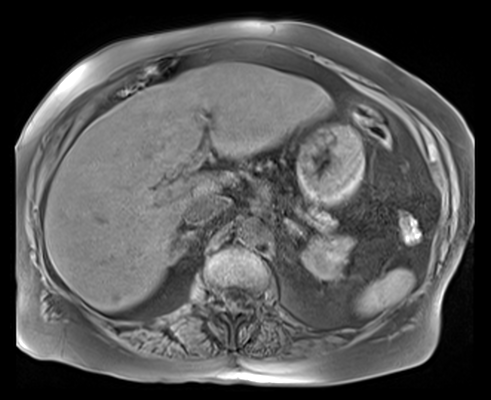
MRI abdomen, liver protocol, axial slice.
Unenhanced T1 fat-sat.
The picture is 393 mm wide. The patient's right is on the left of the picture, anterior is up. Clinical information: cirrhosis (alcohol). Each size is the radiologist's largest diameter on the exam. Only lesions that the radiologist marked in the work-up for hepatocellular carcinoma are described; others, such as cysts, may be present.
There is a 16 mm segment VII lesion. It can be seen on pre-contrast T1. This slice passes off its center.
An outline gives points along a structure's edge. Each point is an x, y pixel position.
The outline of the lesion runs through 114,294 119,297 119,300 116,302 112,300. Reading of the full exam: LR-5, definitely HCC. Diagnosed as hepatocellular carcinoma on imaging.